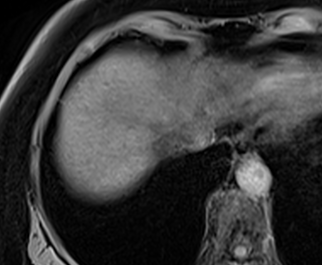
MRI of the liver with gadolinium, six matched axial images.
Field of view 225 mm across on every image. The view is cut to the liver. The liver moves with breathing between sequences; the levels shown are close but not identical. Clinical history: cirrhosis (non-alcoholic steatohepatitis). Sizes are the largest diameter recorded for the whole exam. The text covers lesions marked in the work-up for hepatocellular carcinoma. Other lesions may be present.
Image 1 of 6: Fat-suppressed T1 before contrast. The observation of 1.3 cm in segment VIII cannot be told from the liver on pre-contrast T1.
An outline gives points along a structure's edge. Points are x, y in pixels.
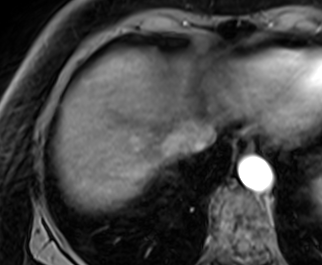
Image 2 of 6: Arterial phase, first of three in one breath-hold.
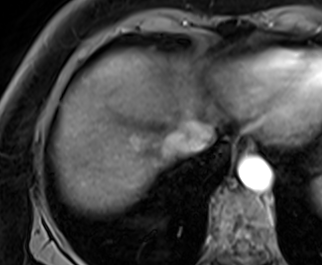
Image 3 of 6: Arterial phase, second of three in one breath-hold.
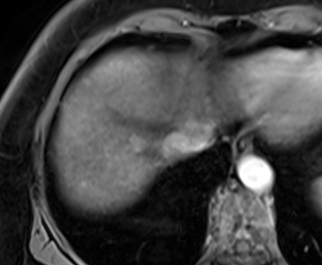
Image 4 of 6: Third of three arterial acquisitions. The observation enhances more than the liver in the arterial phase. The outline of the observation runs through 132,135 143,139 145,142 143,148 134,150 133,145 130,142 130,137.
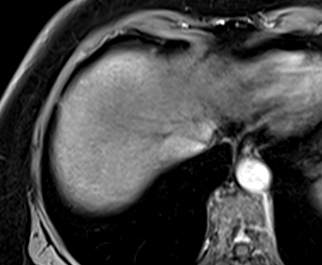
Image 5 of 6: Fat-suppressed T1, portal venous phase. The observation is not visible in the portal venous phase.
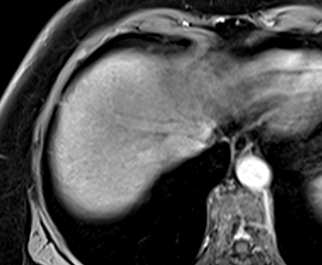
Image 6 of 6: T1 fat-sat after contrast, delayed phase. The observation cannot be told from the liver in the delayed phase.
Findings: It is small, is seen only after contrast and enhances in the arterial phase without washout, which fits nodule-like arterial phase hyperenhancement (NAPH).
Conclusion: 1.3 cm segment VIII observation. Major LI-RADS features recorded: arterial phase hyperenhancement. LI-RADS category LR-3 (intermediate probability of malignancy). The radiologist's working diagnosis was a dysplastic nodule.